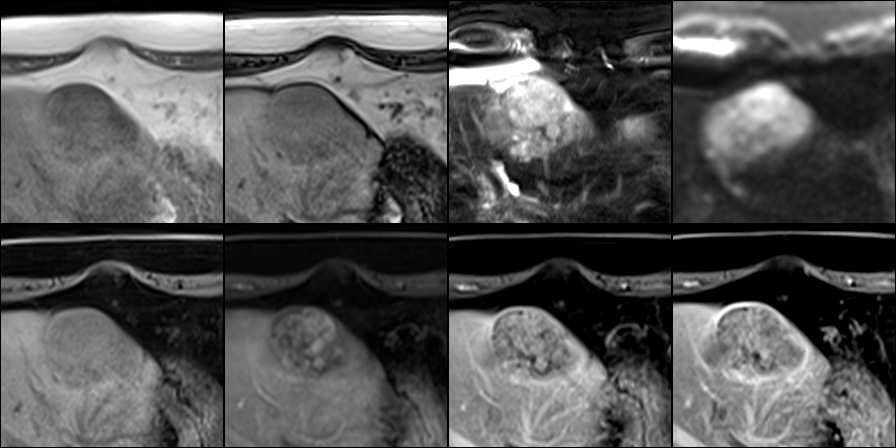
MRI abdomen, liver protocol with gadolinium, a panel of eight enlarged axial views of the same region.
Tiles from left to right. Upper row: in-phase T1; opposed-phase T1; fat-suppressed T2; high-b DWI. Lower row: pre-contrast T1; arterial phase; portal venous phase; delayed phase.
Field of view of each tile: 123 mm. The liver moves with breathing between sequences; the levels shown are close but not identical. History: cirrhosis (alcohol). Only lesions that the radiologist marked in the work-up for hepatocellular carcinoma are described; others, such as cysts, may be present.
There is a 6.2 cm observation in segments 2 and 3. It is hyperintense on T2. It is much brighter than the liver on high b-value diffusion. It is darker than the liver on pre-contrast T1. It is darker than the liver in the arterial phase. It is darker than the liver in the portal venous phase (washout). It shows washout in the delayed phase. An enhancing capsule was recorded for this lesion. Arterial phase hyperenhancement was recorded for this lesion but is not obvious on these views.
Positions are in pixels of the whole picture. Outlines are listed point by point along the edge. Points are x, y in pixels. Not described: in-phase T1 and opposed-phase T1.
On the pre-contrast T1 tile, the outline of the observation runs through 78,308 99,310 106,319 120,322 134,341 133,357 103,371 97,380 65,373 48,361 44,348 48,320 62,310. Outline of the observation on the high-b DWI tile: 761,83 783,86 807,105 811,125 791,148 774,148 743,169 731,169 711,158 703,147 703,114 720,97 740,94. Major features: arterial phase hyperenhancement, washout and an enhancing capsule. Also recorded: mosaic architecture and necrosis. LI-RADS category LR-5 (definitely HCC). HCC by imaging criteria.